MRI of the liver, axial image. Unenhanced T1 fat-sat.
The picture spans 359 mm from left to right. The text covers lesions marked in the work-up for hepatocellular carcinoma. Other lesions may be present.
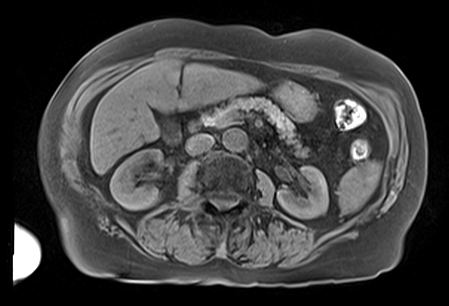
Observation of 14 mm in segment IV. It is mildly hyperintense on pre-contrast T1.
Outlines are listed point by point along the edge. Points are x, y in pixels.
Outline of the observation: (171, 72) (176, 72) (178, 74) (178, 81) (175, 86) (169, 80) (169, 74). With all sequences, the radiologist's category is LR-5 (definitely HCC). Biopsy: well differentiated hepatocellular carcinoma.